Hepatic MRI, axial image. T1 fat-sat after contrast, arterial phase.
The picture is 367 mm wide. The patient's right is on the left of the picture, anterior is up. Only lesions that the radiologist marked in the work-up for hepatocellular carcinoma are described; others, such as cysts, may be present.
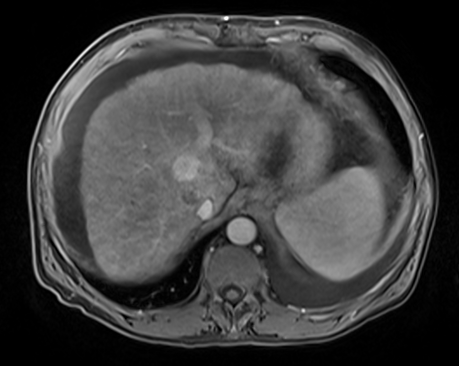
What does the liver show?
A 24 mm segment 8 lesion is seen. It is brighter than the liver in the arterial phase. This image shows a lesion of 28 mm in segment 8. It is darker than the liver in the arterial phase. This slice passes off its center. Arterial phase hyperenhancement was recorded for this lesion but is not obvious on this image.